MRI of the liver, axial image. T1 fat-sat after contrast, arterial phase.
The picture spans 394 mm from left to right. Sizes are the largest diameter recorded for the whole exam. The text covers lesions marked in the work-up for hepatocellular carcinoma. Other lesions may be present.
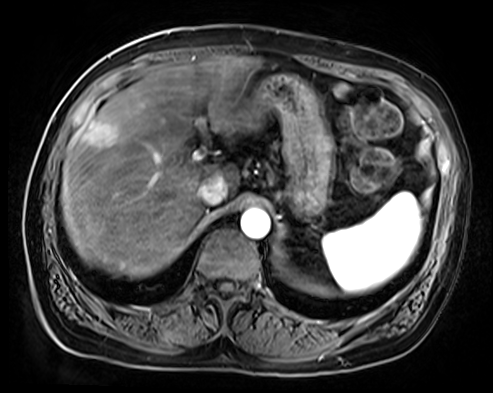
Reading: A 3.5 cm observation in segment 8 is seen. It shows arterial phase hyperenhancement.
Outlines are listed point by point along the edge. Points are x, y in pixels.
Outline of the observation: 97,120 117,125 118,127 118,138 110,147 104,148 91,145 88,142 80,142 80,139 85,133 87,127 92,122.